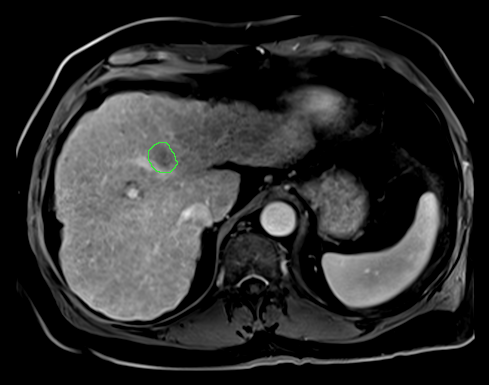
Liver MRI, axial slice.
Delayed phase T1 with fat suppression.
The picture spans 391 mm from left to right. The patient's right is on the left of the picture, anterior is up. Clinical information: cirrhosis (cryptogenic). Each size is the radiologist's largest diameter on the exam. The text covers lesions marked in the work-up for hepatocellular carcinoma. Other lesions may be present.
FINDINGS: 31 mm lesion in segment IV. It shows washout in the delayed phase. This slice passes off its center. An enhancing capsule in the delayed phase was recorded for this lesion.
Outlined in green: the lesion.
IMPRESSION: On the whole exam it was read as LI-RADS LR-5. Diagnosed as hepatocellular carcinoma on imaging.